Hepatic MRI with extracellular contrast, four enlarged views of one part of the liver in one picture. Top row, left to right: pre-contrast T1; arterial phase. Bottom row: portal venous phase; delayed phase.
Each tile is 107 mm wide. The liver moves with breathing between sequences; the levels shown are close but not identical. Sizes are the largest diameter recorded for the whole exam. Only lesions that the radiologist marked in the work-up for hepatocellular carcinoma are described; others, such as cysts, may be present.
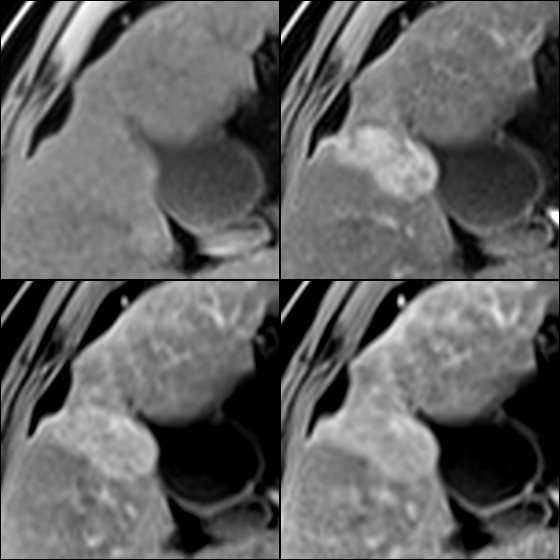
This image shows a 48 mm segment 5 lesion. It shows arterial phase hyperenhancement. It is brighter than the liver in the portal venous phase. It is brighter than the liver in the delayed phase. It is not visible on pre-contrast T1. An enhancing capsule was recorded for this lesion. Washout was recorded for this lesion but is not obvious on these views.
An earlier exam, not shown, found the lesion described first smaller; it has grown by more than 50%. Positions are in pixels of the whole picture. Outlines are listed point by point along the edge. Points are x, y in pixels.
Outline of the lesion on the delayed phase tile: 347,413 402,413 410,417 437,444 433,466 418,478 391,478 369,460 328,445 317,433 320,426 340,420. Major features: arterial phase hyperenhancement, washout, an enhancing capsule and threshold growth. LR-5 (definitely HCC). Tissue diagnosis: well differentiated HCC.